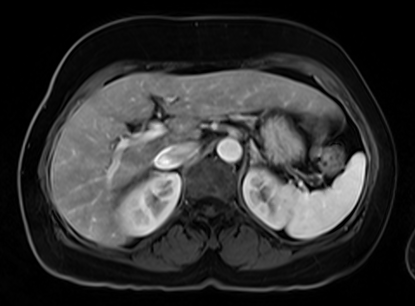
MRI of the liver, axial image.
Fat-suppressed T1, arterial phase.
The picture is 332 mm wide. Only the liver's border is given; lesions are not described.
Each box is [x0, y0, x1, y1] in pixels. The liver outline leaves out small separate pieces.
Bounding box of the liver: [52, 71, 330, 245].